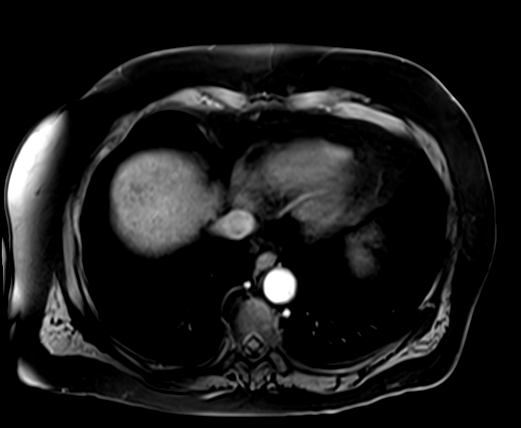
Hepatic MRI, delayed phase T1 with fat suppression, series of eight axial images through the liver, cranial to caudal.
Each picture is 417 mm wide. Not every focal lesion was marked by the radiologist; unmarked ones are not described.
1.
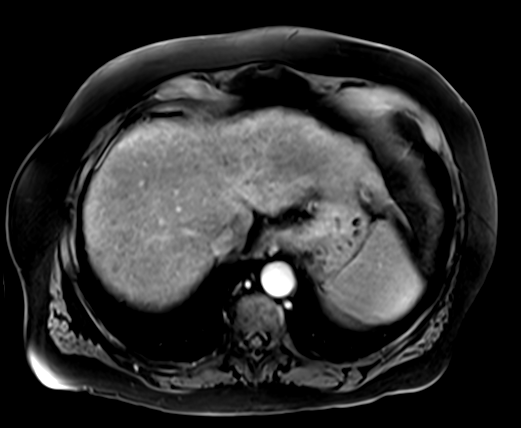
2.
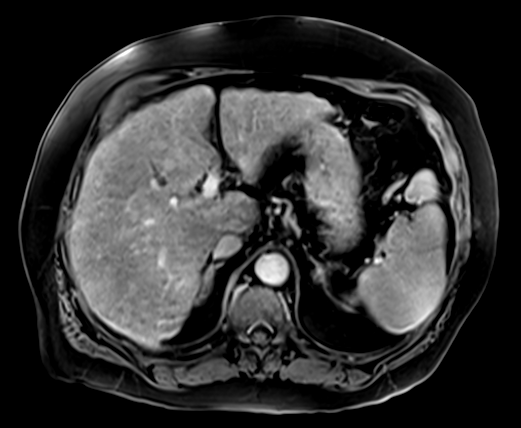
3. A 1.4 cm lesion in segment 5 is about isointense to the liver in the delayed phase and has an enhancing capsule. A 1.5 cm segment 4 lesion is brighter than the liver in the delayed phase and has no enhancing capsule.
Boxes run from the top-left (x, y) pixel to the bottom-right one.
Bounding box of the lesion in segment 5: (131, 198) to (145, 210). The lesion in segment 4 lies within (165, 160) to (174, 170).
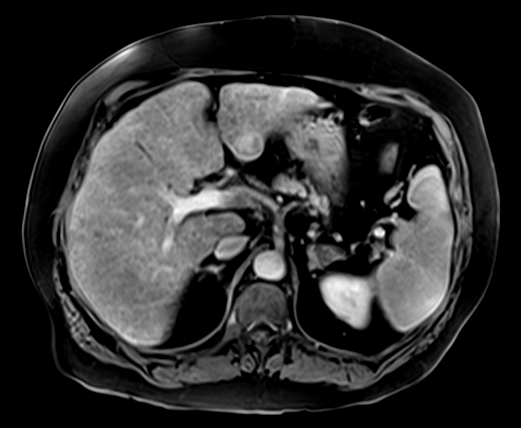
4. A 2.5 cm segment 3 lesion is brighter than the liver in the delayed phase and has an enhancing capsule. The lesion in segment 3 lies within (234, 133) to (262, 160).
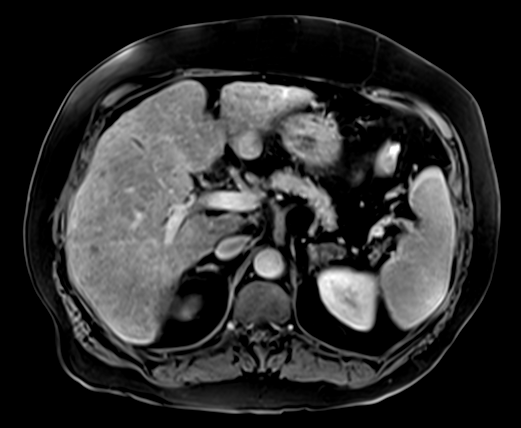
5. A lesion of 1.7 cm in segment 6 has nearly the same signal as the liver in the delayed phase and has an enhancing capsule. Bounding box of the lesion in segment 6: (142, 242) to (157, 260). The lesion in segment 3 is seen again. Bounding box of the lesion in segment 3: (237, 132) to (261, 158).
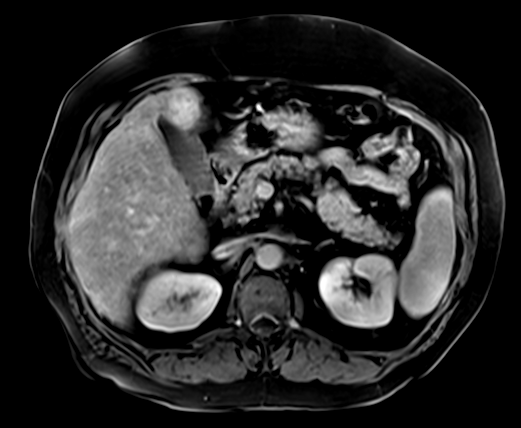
6.
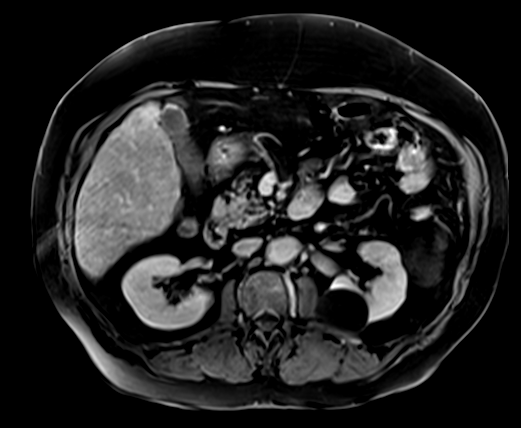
7.
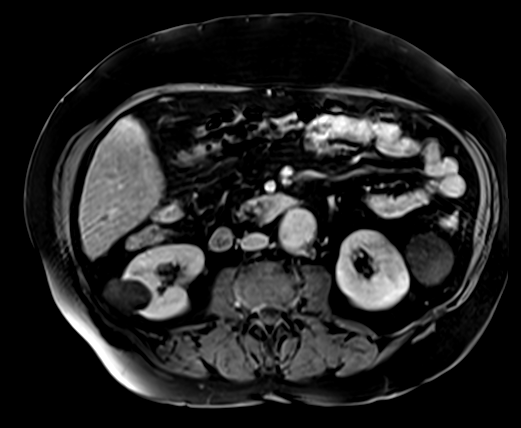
8.
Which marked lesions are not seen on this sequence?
The lesion of 1.1 cm in segment 7 cannot be told from the liver in the delayed phase.
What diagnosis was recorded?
Five lesions marked on this exam: 1.7 cm lesion in segment 6, LR-5, HCC by imaging; lesion of 1.5 cm in segment 4, LR-4, presumed dysplastic nodule; 1.4 cm lesion in segment 5, LR-5, HCC by imaging; 1.1 cm lesion in segment 7, LR-3, presumed dysplastic nodule; 2.5 cm segment 3 lesion, LR-5, HCC by imaging. Recorded pattern: multiple tumors; Barcelona criteria: early stage. The liver is cirrhotic. Background liver as recorded for the exam: moderate cirrhotic distortion and varices as a sign of portal hypertension.